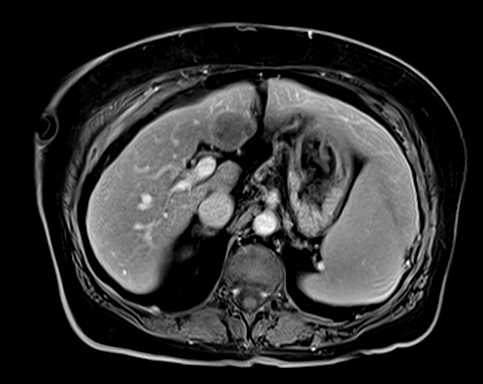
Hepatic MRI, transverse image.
T1 fat-sat after contrast, portal venous phase.
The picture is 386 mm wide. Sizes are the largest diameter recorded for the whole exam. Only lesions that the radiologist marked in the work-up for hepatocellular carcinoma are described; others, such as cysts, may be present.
A 44 mm lesion in segment 4 is seen. It washes out in the portal venous phase. An enhancing capsule in the portal venous phase was recorded for this lesion.
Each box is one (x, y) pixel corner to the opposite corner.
Position of the lesion: (210, 110) to (255, 148). On the whole exam it was read as LR-5, definitely HCC. HCC by imaging criteria.